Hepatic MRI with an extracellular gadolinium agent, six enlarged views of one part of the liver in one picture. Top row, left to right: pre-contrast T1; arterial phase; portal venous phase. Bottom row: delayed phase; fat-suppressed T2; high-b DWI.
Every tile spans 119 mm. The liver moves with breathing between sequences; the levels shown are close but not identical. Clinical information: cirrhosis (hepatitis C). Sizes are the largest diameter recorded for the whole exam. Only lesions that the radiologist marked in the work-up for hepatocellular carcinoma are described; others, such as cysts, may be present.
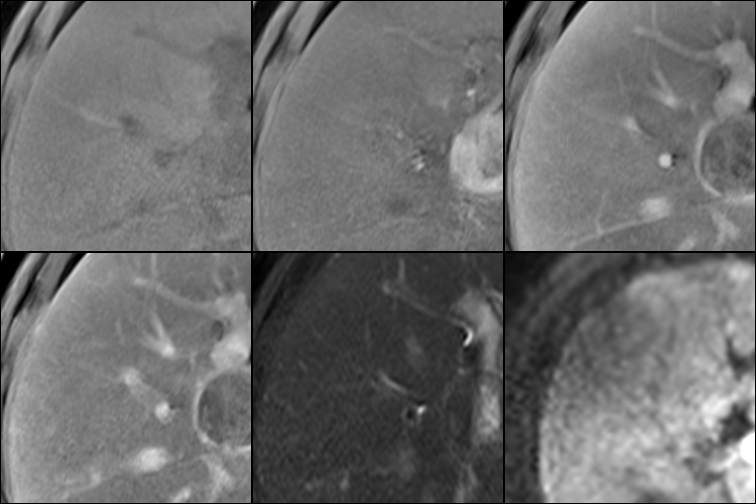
- Findings: This image shows a 22 mm segment 8 observation. It has nearly the same signal as the liver on pre-contrast T1. It has no correlate in the arterial phase, in the portal venous phase, in the delayed phase, on T2 or on high b-value diffusion.
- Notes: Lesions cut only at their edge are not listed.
- Impression: 22 mm segment 8 observation. LR-3, intermediate probability of malignancy. Biopsy showed a dysplastic nodule.